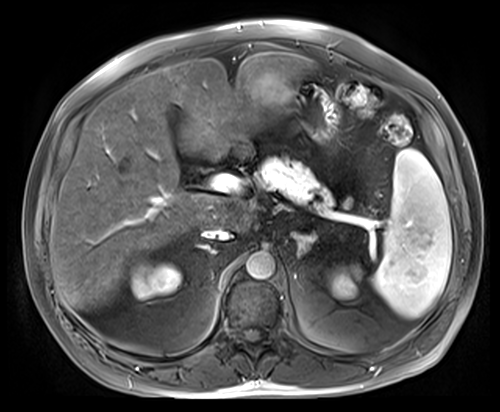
Liver MRI, axial image.
Fat-suppressed T1, arterial phase.
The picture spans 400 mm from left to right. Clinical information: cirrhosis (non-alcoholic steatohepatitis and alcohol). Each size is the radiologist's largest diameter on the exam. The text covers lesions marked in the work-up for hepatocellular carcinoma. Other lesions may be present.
{"findings": "A mass of 42 mm in segment 3 is seen. It shows arterial phase hyperenhancement.", "impression": "Reading of the full exam: LR-5 (definitely HCC). HCC by imaging criteria."}